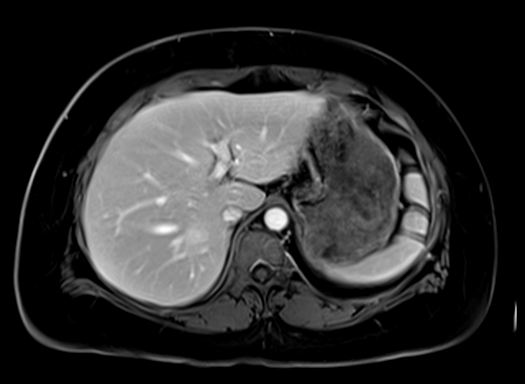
MRI of the liver, axial image.
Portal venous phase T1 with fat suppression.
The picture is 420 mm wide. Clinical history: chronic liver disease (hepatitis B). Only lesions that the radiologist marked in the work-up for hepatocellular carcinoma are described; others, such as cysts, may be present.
Findings: A 21 mm segment 7 observation is seen. It is brighter than the liver in the portal venous phase and has no enhancing capsule. Washout in the portal venous phase was recorded for this lesion but is not obvious on this image.
IMPRESSION: Reading of the full exam: LI-RADS category LR-5 (definitely HCC). Biopsy showed well differentiated hepatocellular carcinoma.